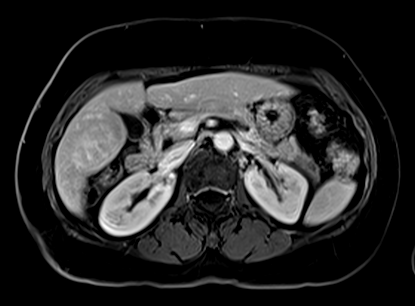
Hepatic MRI, axial slice.
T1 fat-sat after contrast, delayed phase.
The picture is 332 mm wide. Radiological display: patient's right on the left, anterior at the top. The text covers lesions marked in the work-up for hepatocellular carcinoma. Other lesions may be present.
There is a 4.7 cm observation in segment V. It has nearly the same signal as the liver in the delayed phase. The radiologist also recorded an enhancing capsule in the delayed phase. Washout in the delayed phase was recorded for this lesion and is subtle at most on this image.
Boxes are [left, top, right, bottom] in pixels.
Bounding box of the observation: [75, 127, 119, 168]. Reading of the full exam: LR-5, definitely HCC. Tissue diagnosis: well differentiated HCC.